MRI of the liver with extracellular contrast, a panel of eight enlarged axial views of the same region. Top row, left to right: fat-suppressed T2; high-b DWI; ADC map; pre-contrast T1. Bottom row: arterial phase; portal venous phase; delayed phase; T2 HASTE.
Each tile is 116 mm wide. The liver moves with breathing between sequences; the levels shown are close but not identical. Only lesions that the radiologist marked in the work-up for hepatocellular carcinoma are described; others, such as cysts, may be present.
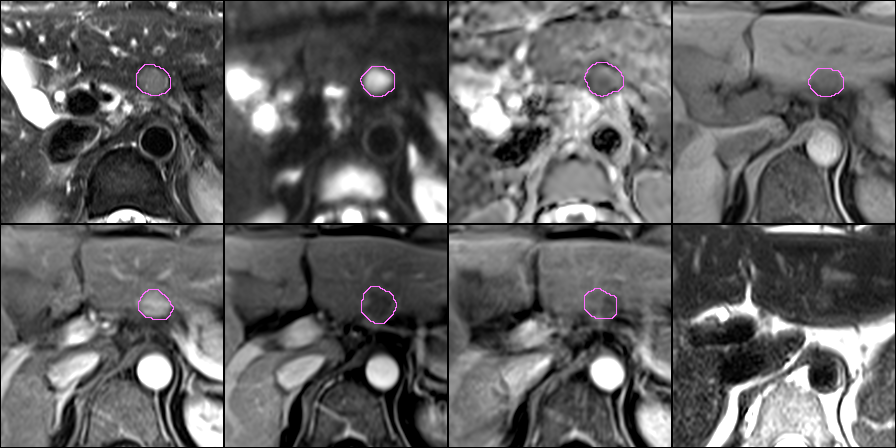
- Findings: This image shows an 18 mm lesion in segment 3. It is hyperintense on T2. It is markedly hyperintense on high b-value diffusion. It is visible on the ADC map. It is hypointense on pre-contrast T1. It is hyperenhancing in the arterial phase. It is darker than the liver in the portal venous phase (washout). It is darker than the liver in the delayed phase (washout). The radiologist also recorded an enhancing capsule.
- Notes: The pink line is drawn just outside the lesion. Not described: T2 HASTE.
- Impression: Lesion of 18 mm in segment 3. LI-RADS category LR-5 (definitely HCC). Biopsy: moderately differentiated hepatocellular carcinoma.